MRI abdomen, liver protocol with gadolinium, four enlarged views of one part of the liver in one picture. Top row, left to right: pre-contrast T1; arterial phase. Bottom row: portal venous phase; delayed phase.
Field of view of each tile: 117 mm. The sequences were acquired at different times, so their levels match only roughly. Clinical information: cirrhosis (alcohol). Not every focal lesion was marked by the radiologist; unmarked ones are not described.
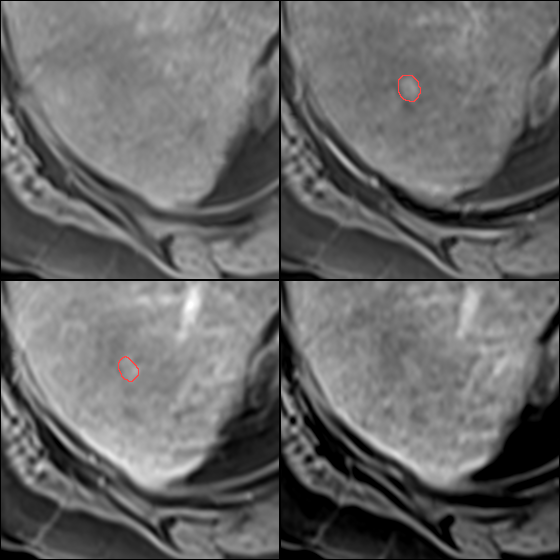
FINDINGS: There is a 1.1 cm lesion in segment VII. It is hyperenhancing in the arterial phase. It does not wash out in the portal venous phase and has no enhancing capsule. It is not visible on pre-contrast T1 or in the delayed phase. It is small, is seen only after contrast and enhances in the arterial phase without washout, which fits nodule-like arterial phase hyperenhancement (NAPH).
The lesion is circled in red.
Summary: 1.1 cm lesion in segment VII. LR-3 (intermediate probability of malignancy). Recorded as a presumed dysplastic nodule; not diagnosed as HCC.